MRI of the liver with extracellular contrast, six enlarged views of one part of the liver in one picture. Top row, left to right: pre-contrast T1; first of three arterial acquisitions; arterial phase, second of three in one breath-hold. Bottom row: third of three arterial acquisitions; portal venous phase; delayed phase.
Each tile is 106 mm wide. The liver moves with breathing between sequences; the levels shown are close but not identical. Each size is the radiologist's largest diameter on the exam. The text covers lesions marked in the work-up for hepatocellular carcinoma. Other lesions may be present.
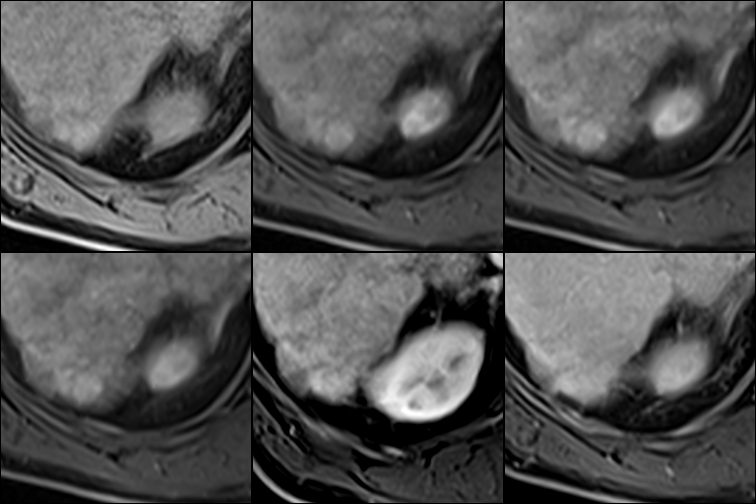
There is a 16 mm segment 7 observation. It is slightly brighter than the liver on pre-contrast T1. It is brighter than the liver in the arterial phase. It stays brighter than the liver in the portal venous phase (no washout) and has no enhancing capsule. It cannot be told from the liver in the delayed phase. Major features: arterial phase hyperenhancement. LI-RADS category LR-3 (intermediate probability of malignancy). Recorded as a presumed dysplastic nodule; not diagnosed as HCC.